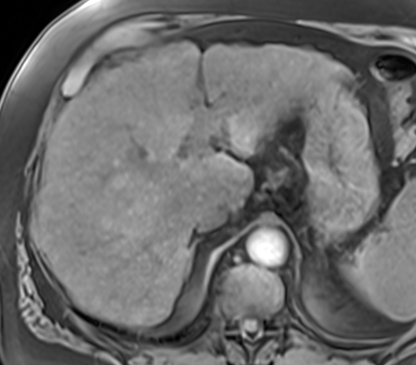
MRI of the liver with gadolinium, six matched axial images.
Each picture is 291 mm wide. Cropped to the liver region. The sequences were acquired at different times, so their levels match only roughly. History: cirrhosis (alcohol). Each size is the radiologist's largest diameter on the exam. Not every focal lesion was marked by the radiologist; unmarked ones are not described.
(1/6) Fat-suppressed T1 before contrast. A 1.4 cm segment V observation is brighter than the liver on pre-contrast T1.
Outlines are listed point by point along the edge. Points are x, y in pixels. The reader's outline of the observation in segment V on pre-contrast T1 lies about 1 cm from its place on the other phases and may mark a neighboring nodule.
Outline of the observation in segment V: 120,175 126,182 118,187 114,184 114,180.
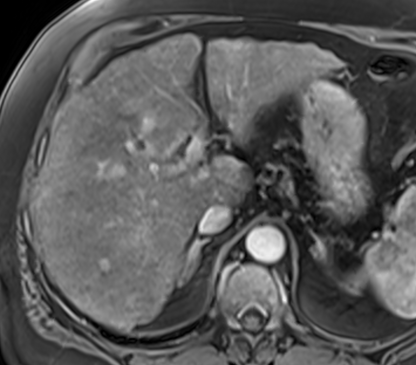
(2/6) T1 fat-sat after contrast, arterial phase. The observation in segment V is hyperenhancing in the arterial phase. Outline of the observation in segment V: 115,164 121,164 126,169 123,176 113,177 108,173 109,168.
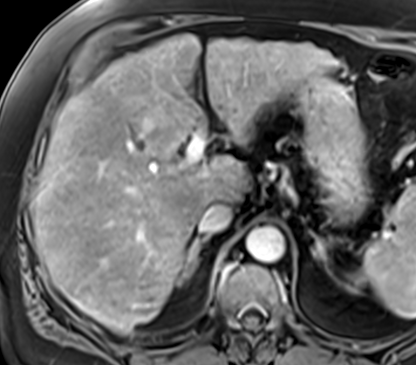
(3/6) T1 fat-sat after contrast, portal venous phase. The observation in segment V has nearly the same signal as the liver in the portal venous phase. Outline of the observation in segment V: 117,161 121,163 122,169 115,174 111,174 109,168.
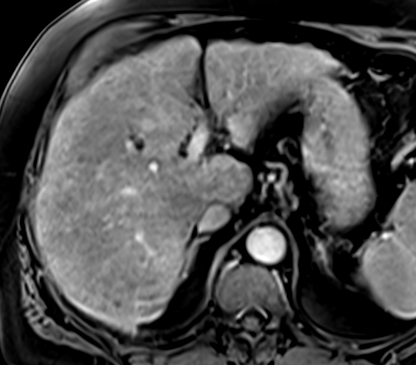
(4/6) Fat-suppressed T1, delayed phase. The observation in segment V has nearly the same signal as the liver in the delayed phase and is bordered by an enhancing capsule. Outline of the observation in segment V: 109,164 113,164 116,168 115,176 106,176 104,174 104,169.
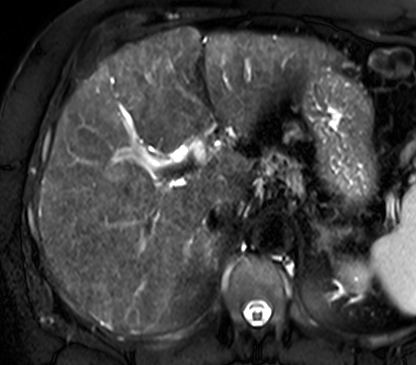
(5/6) T2 fat-sat. The observation in segment V is slightly brighter than the liver on T2. The outline of the observation in segment V runs through 118,166 123,166 126,170 126,174 116,180 109,179 109,172.
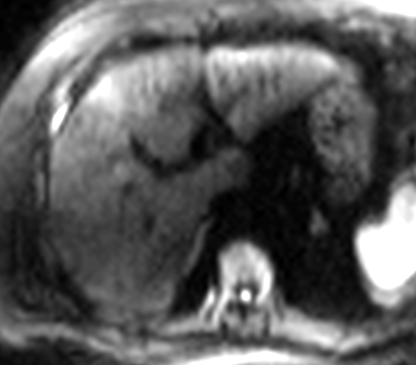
(6/6) DWI at high b-value (b = 800 s/mm²). The observation in segment V is not visible on high b-value diffusion.
The radiologist also recorded washout, which is at most subtle on these images. Major LI-RADS features recorded: arterial phase hyperenhancement, washout and an enhancing capsule. LR-5 (definitely HCC). HCC by imaging criteria. Another marked finding is a 1.5 cm observation in segment IV (LR-4, presumed dysplastic nodule). Another marked finding is an observation of 1.1 cm in segment VII (LR-3, presumed dysplastic nodule).